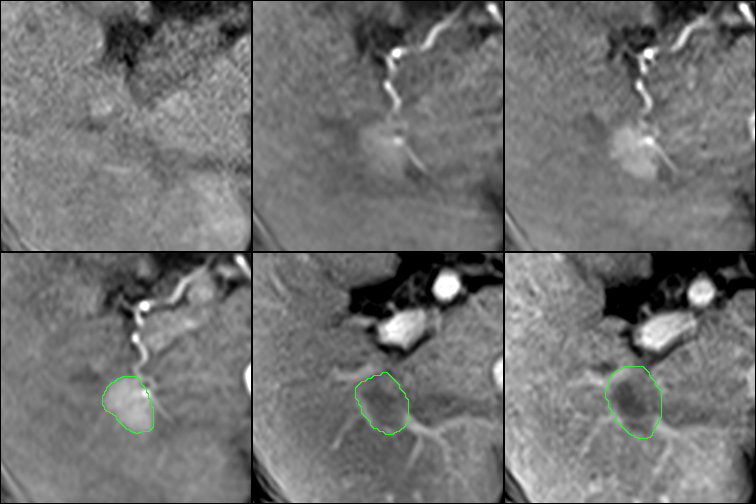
Hepatic MRI with an extracellular gadolinium agent, six enlarged views of one part of the liver in one picture.
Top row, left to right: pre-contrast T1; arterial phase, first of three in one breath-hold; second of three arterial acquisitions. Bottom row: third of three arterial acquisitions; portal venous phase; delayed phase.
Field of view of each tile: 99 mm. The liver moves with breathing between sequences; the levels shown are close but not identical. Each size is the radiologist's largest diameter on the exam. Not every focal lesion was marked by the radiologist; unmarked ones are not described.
{"findings": "This image shows a 29 mm segment VII lesion. It is hyperenhancing in the arterial phase. It washes out in the portal venous phase and has an enhancing capsule. It is darker than the liver in the delayed phase (washout). It is not visible on pre-contrast T1.",
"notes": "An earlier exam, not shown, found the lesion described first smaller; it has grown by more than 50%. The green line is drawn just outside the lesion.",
"impression": "Lesion of 29 mm in segment VII. Major LI-RADS features recorded: arterial phase hyperenhancement, washout, an enhancing capsule and threshold growth. LI-RADS category LR-5 (definitely HCC). Diagnosed as hepatocellular carcinoma on imaging."}